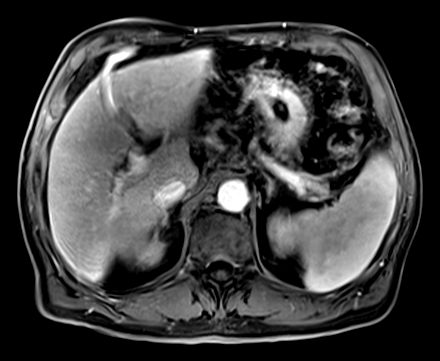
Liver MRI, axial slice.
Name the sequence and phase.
Portal venous phase T1 with fat suppression.
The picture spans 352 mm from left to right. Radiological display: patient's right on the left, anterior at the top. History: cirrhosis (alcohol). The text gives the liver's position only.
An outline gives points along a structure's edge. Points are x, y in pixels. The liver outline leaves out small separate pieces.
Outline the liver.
Liver outline: (208, 45) (216, 45) (221, 50) (220, 60) (212, 77) (211, 84) (206, 92) (205, 98) (202, 100) (197, 116) (189, 125) (182, 126) (180, 128) (166, 128) (150, 119) (144, 113) (131, 117) (131, 141) (134, 153) (141, 154) (151, 148) (154, 148) (159, 143) (177, 143) (185, 145) (190, 148) (196, 158) (197, 171) (193, 181) (188, 184) (185, 173) (177, 168) (167, 168) (153, 181) (150, 193) (162, 200) (163, 211) (157, 218) (154, 226) (128, 255) (114, 261) (86, 260) (79, 257) (61, 238) (56, 225) (56, 216) (52, 209) (53, 148) (59, 127) (66, 114) (77, 97) (91, 85) (102, 72) (121, 68) (150, 57) (175, 53) (177, 51) (192, 51).